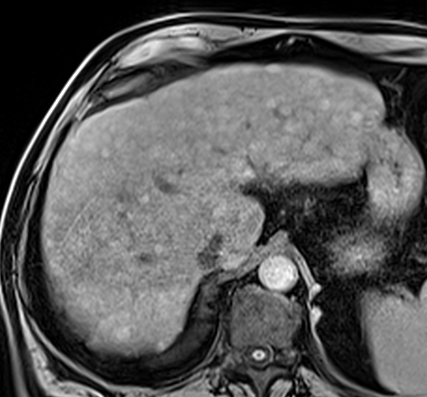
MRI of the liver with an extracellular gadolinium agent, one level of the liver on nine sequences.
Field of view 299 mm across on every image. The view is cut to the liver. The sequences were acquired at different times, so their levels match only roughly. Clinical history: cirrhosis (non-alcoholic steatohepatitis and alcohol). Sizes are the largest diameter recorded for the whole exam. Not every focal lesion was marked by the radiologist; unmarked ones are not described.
1. Unenhanced T1 fat-sat.
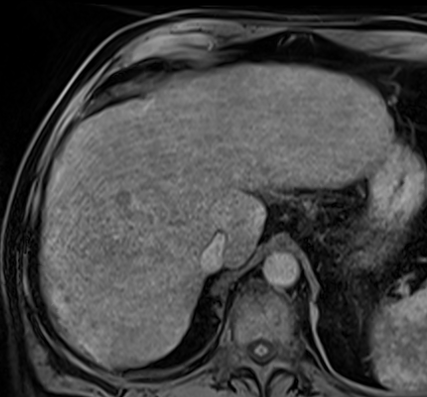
2. T1 fat-sat after contrast, arterial phase.
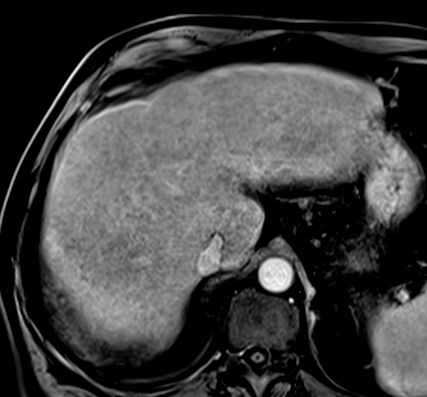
3. T1 fat-sat after contrast, portal venous phase.
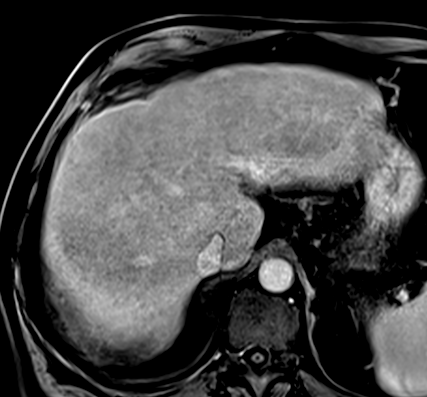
4. T1 fat-sat after contrast, delayed phase.
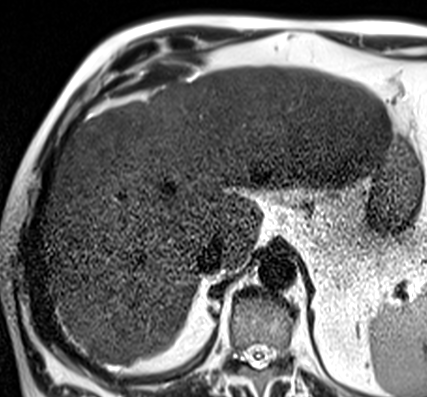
5. T2 HASTE.
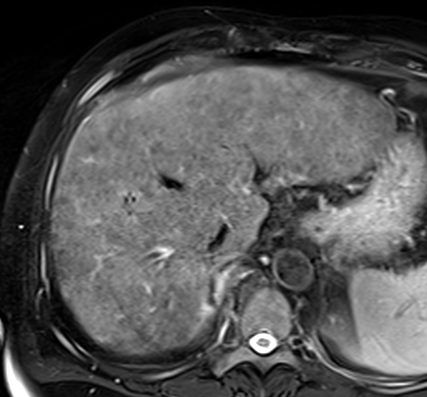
6. T2 fat-sat.
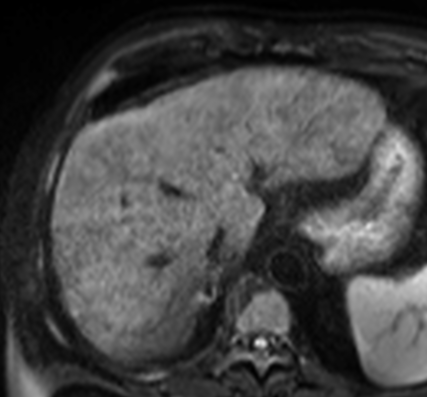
7. Diffusion-weighted, low b-value, b50.
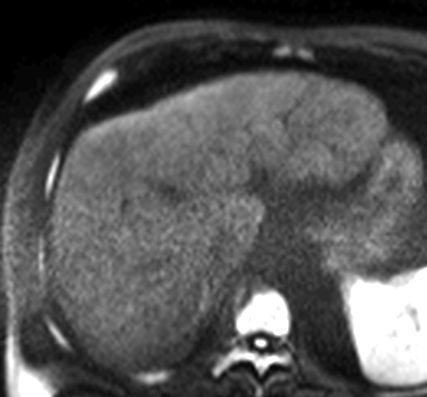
8. DWI at high b-value (b = 800 s/mm²).
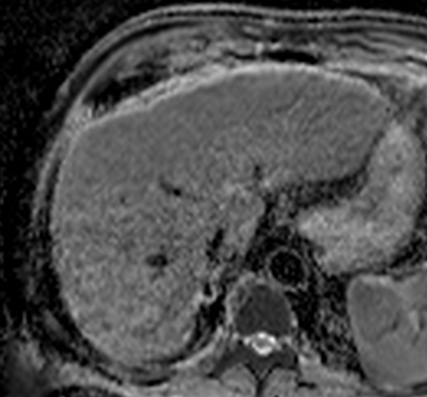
9. Apparent diffusion coefficient map.
No HCC was found on this exam.